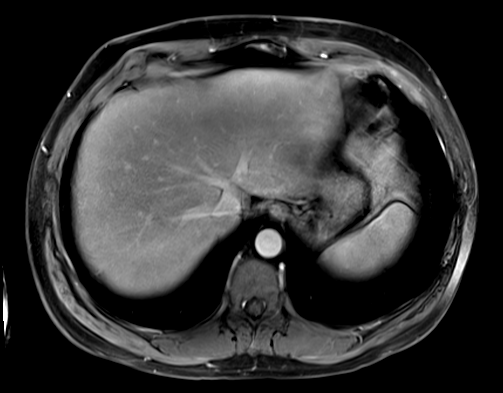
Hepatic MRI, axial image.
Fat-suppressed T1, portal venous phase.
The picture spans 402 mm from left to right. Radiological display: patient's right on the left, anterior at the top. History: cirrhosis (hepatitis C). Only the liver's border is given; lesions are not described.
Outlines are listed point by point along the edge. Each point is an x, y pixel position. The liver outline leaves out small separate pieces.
The liver's border passes through 239,70 279,73 331,73 337,86 336,125 328,139 317,149 313,176 304,186 276,196 261,196 249,192 238,184 234,184 233,185 239,191 246,194 247,202 246,205 243,206 240,206 240,203 228,191 221,190 219,199 211,212 211,217 222,219 234,215 238,218 238,221 234,227 201,253 192,268 179,281 153,292 123,290 109,285 86,261 79,236 76,193 80,158 82,156 82,150 87,134 107,109 118,100 132,92 172,90 187,85 210,82 230,72.